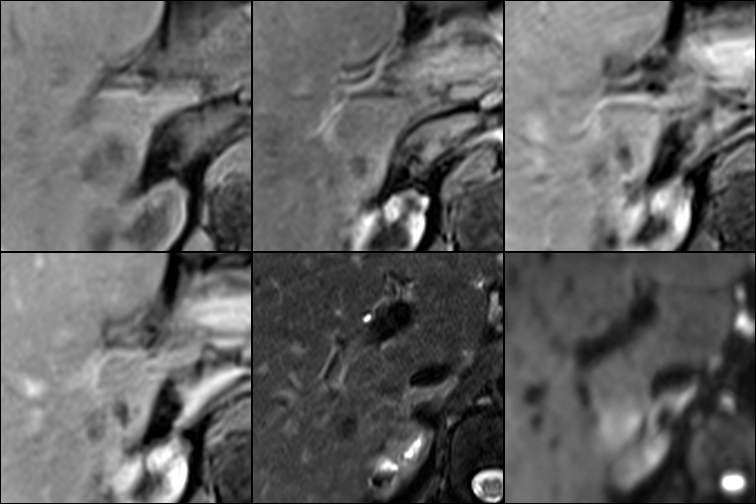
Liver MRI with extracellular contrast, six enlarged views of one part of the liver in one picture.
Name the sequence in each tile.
Tiles from left to right. Upper row: pre-contrast T1; arterial phase; portal venous phase. Lower row: delayed phase; fat-suppressed T2; high-b DWI.
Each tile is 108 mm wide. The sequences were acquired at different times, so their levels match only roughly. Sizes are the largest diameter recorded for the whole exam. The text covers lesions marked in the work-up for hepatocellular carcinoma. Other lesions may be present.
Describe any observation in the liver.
A 3.0 cm segment VII mass is seen. It has low signal on pre-contrast T1. It enhances more than the liver in the arterial phase. It washes out in the portal venous phase and has no enhancing capsule. It washes out in the delayed phase. It has nearly the same signal as the liver on T2. It is hyperintense on high b-value diffusion.
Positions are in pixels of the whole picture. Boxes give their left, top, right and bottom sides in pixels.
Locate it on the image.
Position of the mass on the pre-contrast T1 tile: left=85, top=141, right=141, bottom=199.
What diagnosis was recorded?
3.0 cm segment VII mass. Major features: arterial phase hyperenhancement and washout. Further features on the exam: fat in the lesion. LR-5 (definitely HCC). Tissue diagnosis: well differentiated HCC.